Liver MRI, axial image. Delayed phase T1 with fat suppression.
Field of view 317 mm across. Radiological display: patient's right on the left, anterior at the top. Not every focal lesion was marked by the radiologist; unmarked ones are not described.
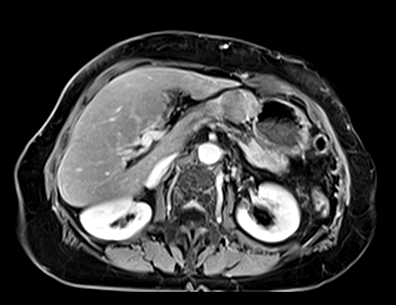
A mass of 3.2 cm in the liver is seen. It washes out in the delayed phase. An enhancing capsule in the delayed phase was recorded for this lesion.
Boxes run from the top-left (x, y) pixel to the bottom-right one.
Position of the mass: (220, 90) to (256, 122).